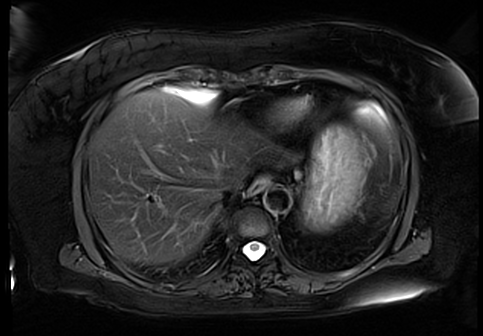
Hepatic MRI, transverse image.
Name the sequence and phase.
T2 with fat suppression.
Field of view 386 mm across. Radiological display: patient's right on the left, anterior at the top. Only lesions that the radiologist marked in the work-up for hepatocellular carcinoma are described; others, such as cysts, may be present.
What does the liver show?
No HCC was found on this exam. No cirrhosis was recorded.
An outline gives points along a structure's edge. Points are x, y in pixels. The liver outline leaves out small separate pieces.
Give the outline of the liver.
The liver's border passes through 141,93 166,93 179,98 184,98 206,110 210,115 210,120 212,122 218,122 220,124 252,131 269,144 287,153 295,154 300,157 289,162 272,162 265,159 253,159 249,163 246,173 242,179 233,188 223,190 220,196 208,207 212,210 220,205 213,223 201,240 182,254 169,261 160,261 158,263 134,261 118,252 106,233 106,228 98,209 98,197 93,180 90,148 95,133 110,114 120,104.